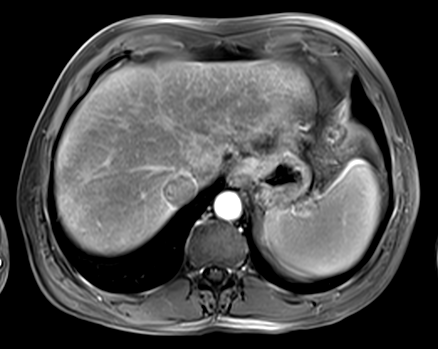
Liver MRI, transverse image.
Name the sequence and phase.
T1 fat-sat after contrast, delayed phase.
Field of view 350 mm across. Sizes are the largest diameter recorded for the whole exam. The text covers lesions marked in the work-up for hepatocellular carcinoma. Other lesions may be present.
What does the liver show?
A 3.2 cm observation in segment 7 is seen. It washes out in the delayed phase and has an enhancing capsule.
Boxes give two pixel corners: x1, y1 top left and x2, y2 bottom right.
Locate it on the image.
Position of the observation: x1=163 y1=173 x2=197 y2=209.
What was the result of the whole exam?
With all sequences, the radiologist's category is LR-5, definitely HCC. Tissue diagnosis: moderately differentiated HCC.